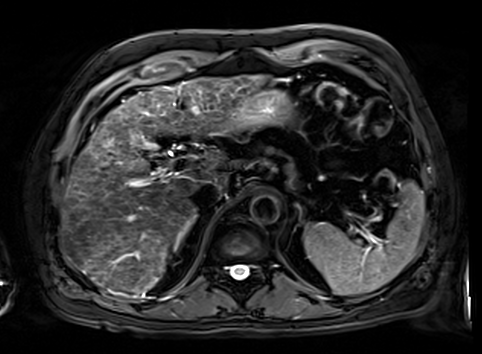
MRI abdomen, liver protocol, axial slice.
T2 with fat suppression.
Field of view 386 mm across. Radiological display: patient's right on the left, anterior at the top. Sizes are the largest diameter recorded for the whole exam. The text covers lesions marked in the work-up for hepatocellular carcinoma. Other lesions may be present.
FINDINGS: 10 mm segment 3 lesion. It is hyperintense on T2.
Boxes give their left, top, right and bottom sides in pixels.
The lesion lies within left=192, top=105, right=200, bottom=115.
Impression: With all sequences, the radiologist's category is LR-5 (definitely HCC). HCC by imaging criteria.